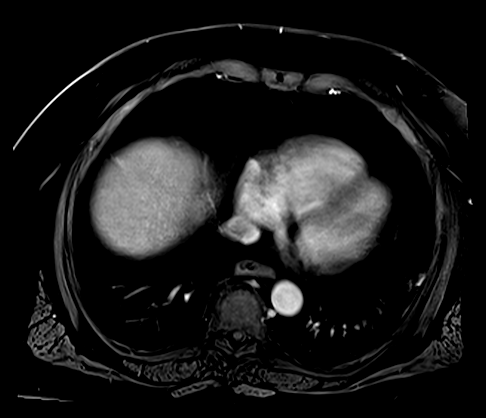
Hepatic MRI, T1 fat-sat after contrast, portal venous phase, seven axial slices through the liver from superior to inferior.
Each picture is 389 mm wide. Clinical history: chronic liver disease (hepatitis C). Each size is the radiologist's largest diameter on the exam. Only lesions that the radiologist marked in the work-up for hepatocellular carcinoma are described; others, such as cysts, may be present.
(1/7)
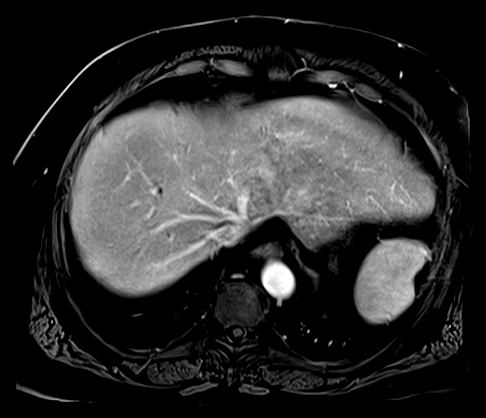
(2/7)
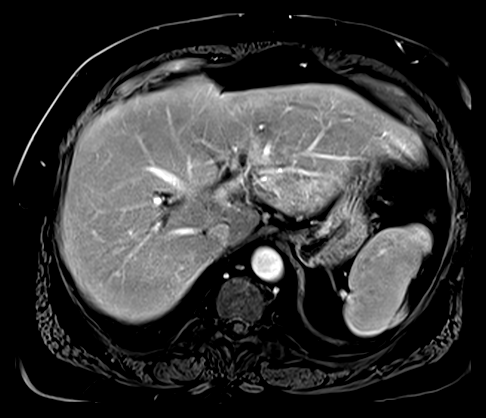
(3/7)
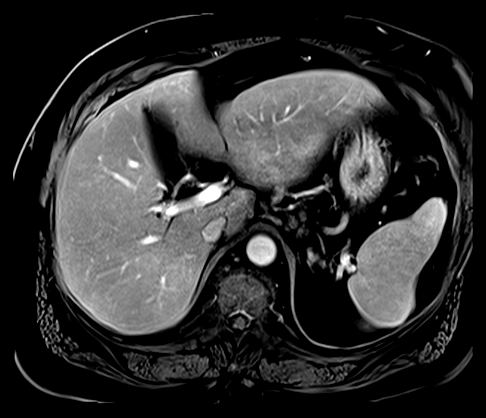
(4/7)
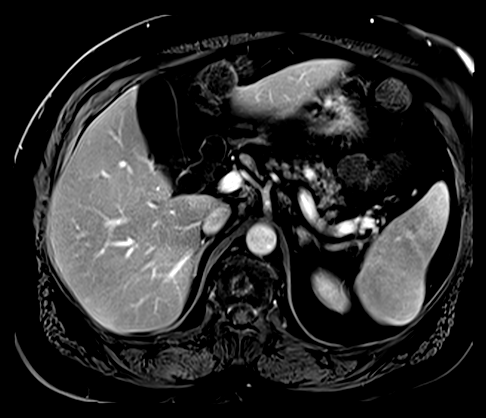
(5/7)
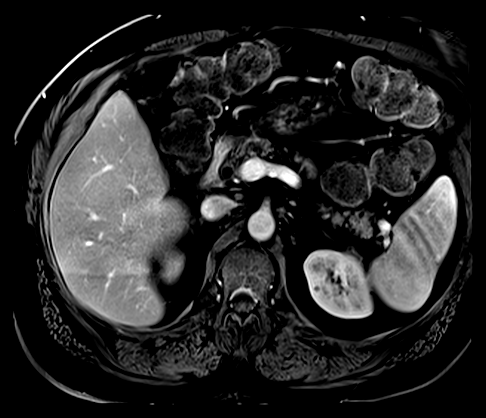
(6/7)
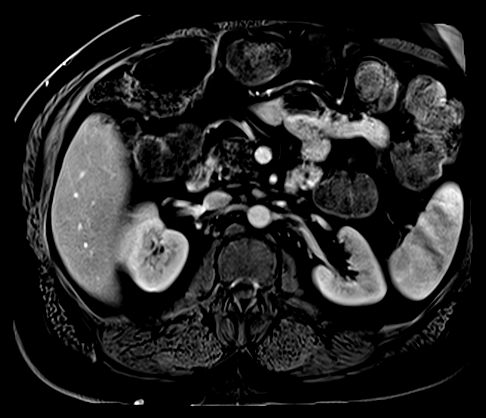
(7/7)
{"impression": "This patient had no HCC."}